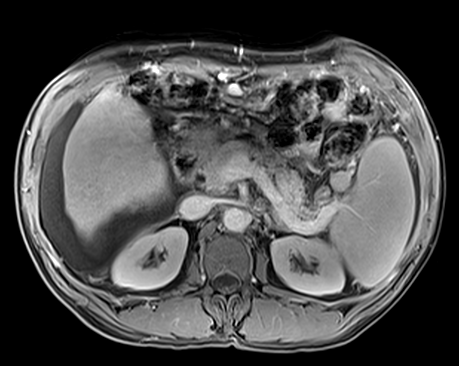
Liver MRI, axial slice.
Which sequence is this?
Delayed phase T1 with fat suppression.
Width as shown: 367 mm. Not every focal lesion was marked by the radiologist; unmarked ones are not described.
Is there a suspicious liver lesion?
An 18 mm segment V nodule is seen. It is darker than the liver in the delayed phase (washout). An enhancing capsule in the delayed phase was recorded for this lesion.
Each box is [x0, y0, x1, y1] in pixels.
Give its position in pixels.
Position of the nodule: [123, 133, 134, 147].
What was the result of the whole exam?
On the whole exam it was read as LR-5 (definitely HCC). Diagnosed as hepatocellular carcinoma on imaging.